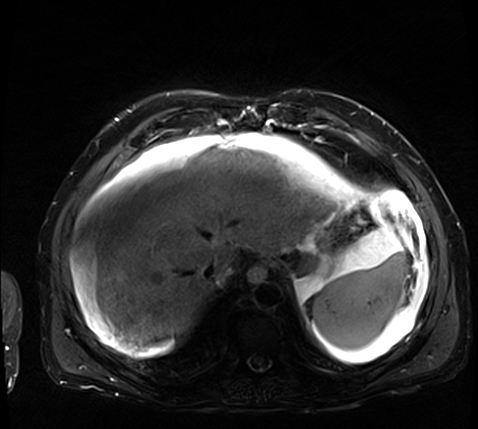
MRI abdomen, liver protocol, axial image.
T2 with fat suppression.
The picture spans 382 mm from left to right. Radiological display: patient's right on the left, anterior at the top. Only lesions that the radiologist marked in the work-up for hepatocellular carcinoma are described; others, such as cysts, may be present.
FINDINGS: A 15 mm segment VII lesion is seen. It can be seen on T2.
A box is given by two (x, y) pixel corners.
Position of the lesion: (151, 270)-(164, 283).
Summary: On the whole exam it was read as LR-5, definitely HCC. Biopsy: moderately differentiated hepatocellular carcinoma.